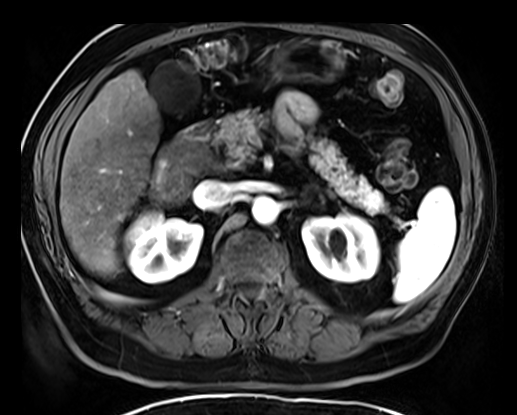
Hepatic MRI, axial slice.
Fat-suppressed T1, arterial phase.
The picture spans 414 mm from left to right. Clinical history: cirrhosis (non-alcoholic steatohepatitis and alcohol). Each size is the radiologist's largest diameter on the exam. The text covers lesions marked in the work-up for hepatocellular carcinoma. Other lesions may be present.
Description: 12 mm lesion in segment 6. It enhances more than the liver in the arterial phase. It is cut away from its widest part here.
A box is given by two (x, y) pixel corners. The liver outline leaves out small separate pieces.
IMPRESSION: On the whole exam it was read as LR-5, definitely HCC. HCC by imaging criteria.
The liver lies within (63, 73)-(212, 275).